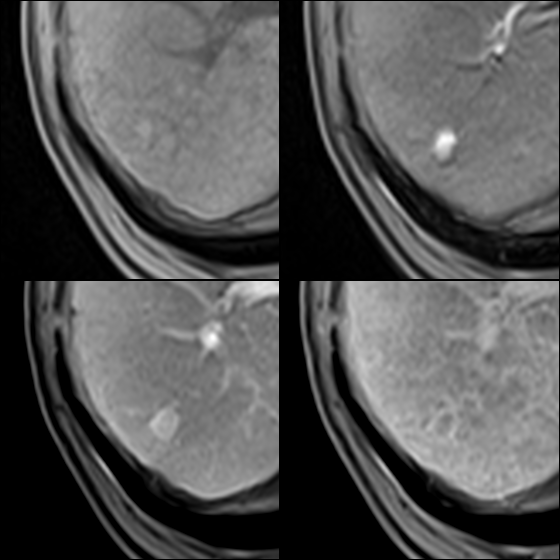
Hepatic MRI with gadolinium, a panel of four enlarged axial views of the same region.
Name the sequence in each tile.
Top row, left to right: pre-contrast T1; arterial phase. Bottom row: portal venous phase; delayed phase.
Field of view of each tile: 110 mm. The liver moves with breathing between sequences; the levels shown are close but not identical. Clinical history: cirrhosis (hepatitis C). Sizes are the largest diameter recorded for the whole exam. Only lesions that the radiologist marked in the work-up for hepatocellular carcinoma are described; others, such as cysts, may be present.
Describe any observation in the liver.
This image shows a 15 mm segment 7 lesion. It is hyperenhancing in the arterial phase. It stays brighter than the liver in the portal venous phase (no washout). It shows washout in the delayed phase and is bordered by an enhancing capsule. It cannot be told from the liver on pre-contrast T1.
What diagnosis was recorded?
15 mm lesion in segment 7. Major LI-RADS features recorded: arterial phase hyperenhancement, washout and an enhancing capsule. LR-5 (definitely HCC). Diagnosed as hepatocellular carcinoma on imaging.